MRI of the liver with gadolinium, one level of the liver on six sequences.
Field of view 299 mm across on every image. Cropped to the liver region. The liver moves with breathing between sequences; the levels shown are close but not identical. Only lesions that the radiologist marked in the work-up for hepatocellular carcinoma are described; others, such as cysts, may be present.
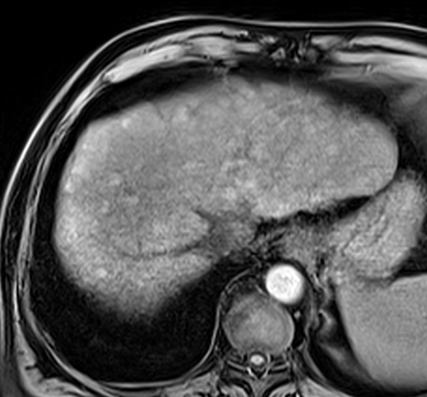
1. Unenhanced T1 fat-sat.
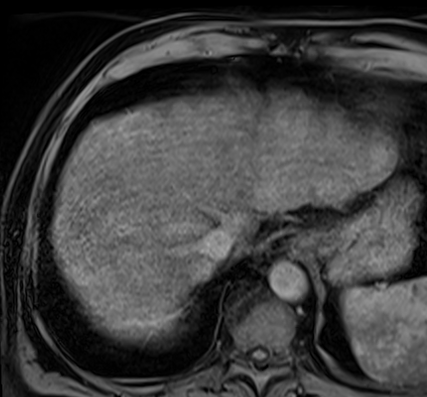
2. T1 fat-sat after contrast, arterial phase.
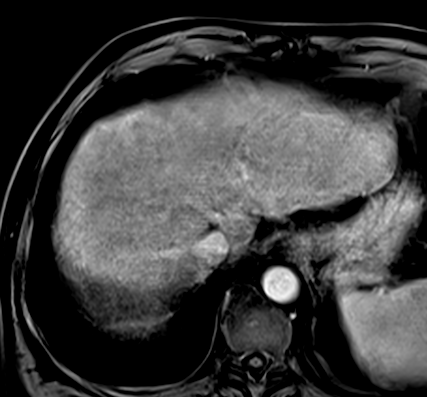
3. Portal venous phase T1 with fat suppression.
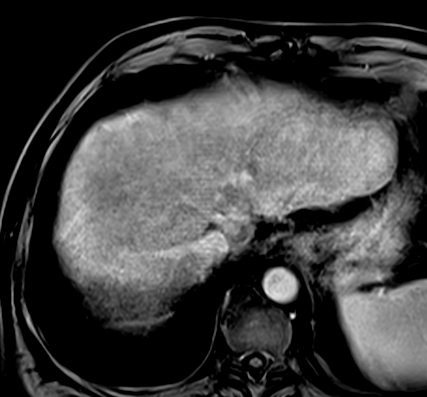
4. T1 fat-sat after contrast, delayed phase.
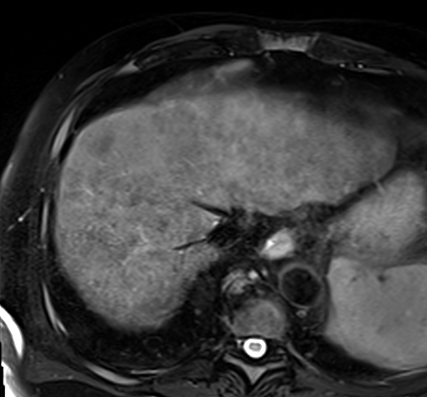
5. T2 fat-sat.
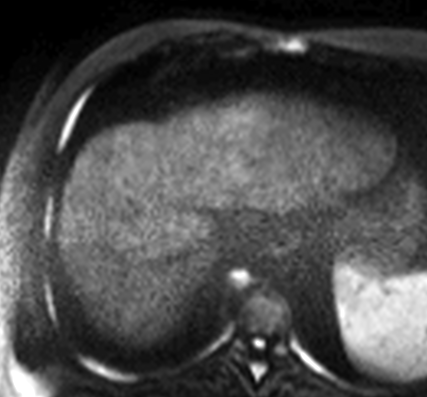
6. Diffusion-weighted, high b-value, b800.
Impression: No hepatocellular carcinoma was diagnosed in this patient. The liver is cirrhotic.